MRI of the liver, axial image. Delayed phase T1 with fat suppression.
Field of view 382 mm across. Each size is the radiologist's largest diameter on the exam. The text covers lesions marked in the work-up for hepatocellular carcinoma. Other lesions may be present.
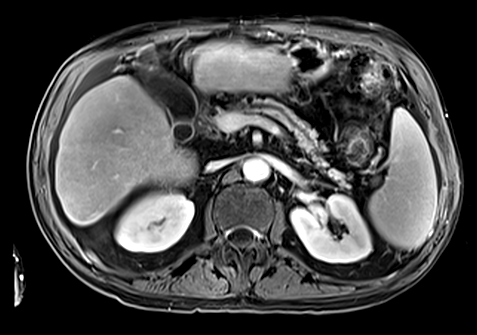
Conclusion: No HCC was found on this exam. Background: cirrhosis.